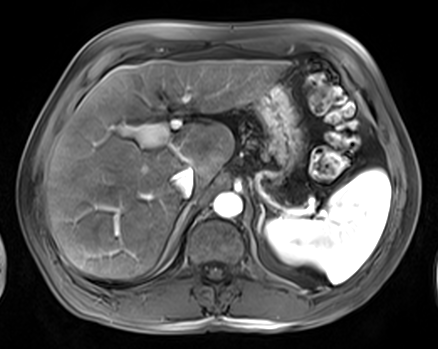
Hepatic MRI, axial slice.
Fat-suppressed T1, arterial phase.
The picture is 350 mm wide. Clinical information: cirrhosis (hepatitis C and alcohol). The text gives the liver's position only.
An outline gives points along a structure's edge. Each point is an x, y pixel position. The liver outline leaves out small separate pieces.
Liver outline: 149,64 284,66 262,88 245,100 230,105 209,106 196,110 169,111 163,115 161,120 155,123 136,123 128,120 117,120 113,123 111,127 113,135 117,138 129,139 139,149 163,148 173,136 190,124 220,126 232,138 232,152 222,165 200,185 191,163 165,178 167,187 178,198 178,201 167,233 155,250 152,262 148,266 132,273 91,273 65,254 55,230 52,200 50,198 50,173 55,153 65,133 74,124 77,116 95,91 106,84 120,70 138,70.